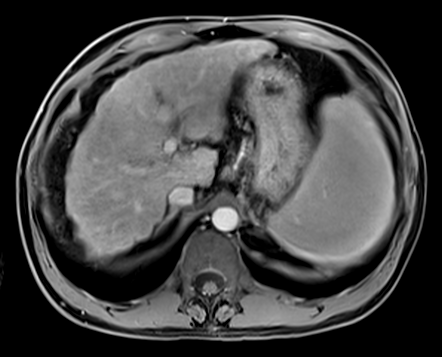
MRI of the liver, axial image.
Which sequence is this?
Fat-suppressed T1, portal venous phase.
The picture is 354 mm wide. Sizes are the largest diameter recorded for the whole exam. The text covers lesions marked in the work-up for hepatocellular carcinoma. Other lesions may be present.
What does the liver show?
No HCC was found on this exam. Known cirrhosis.